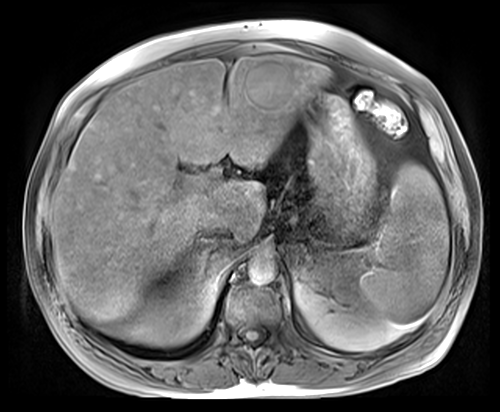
Hepatic MRI, transverse image.
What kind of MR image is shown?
Unenhanced T1 fat-sat.
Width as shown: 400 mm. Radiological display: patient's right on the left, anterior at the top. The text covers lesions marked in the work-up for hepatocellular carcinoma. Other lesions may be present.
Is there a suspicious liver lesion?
This image shows a lesion of 4.2 cm in segment III. It is about isointense to the liver on pre-contrast T1.
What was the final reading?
On the whole exam it was read as LR-5, definitely HCC. HCC by imaging criteria.